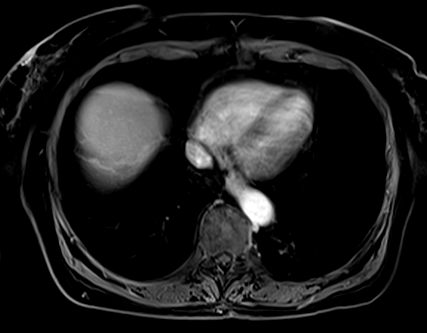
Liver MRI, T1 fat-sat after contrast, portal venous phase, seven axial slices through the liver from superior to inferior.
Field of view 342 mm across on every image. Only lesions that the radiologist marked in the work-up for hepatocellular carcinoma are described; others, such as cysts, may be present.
1.
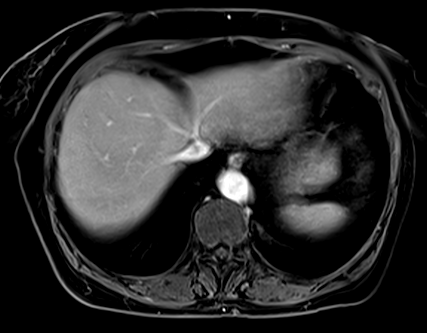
2.
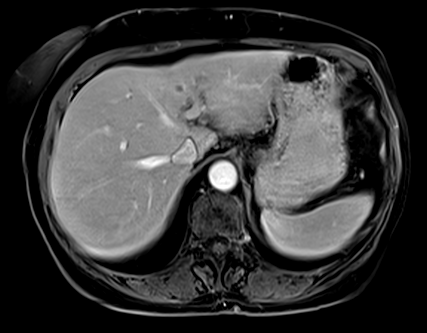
3.
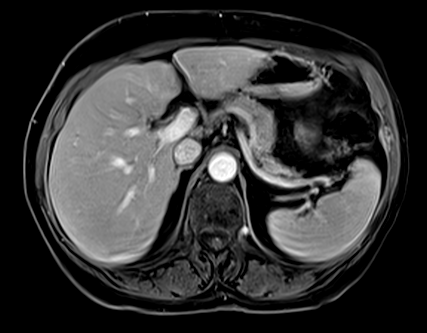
4.
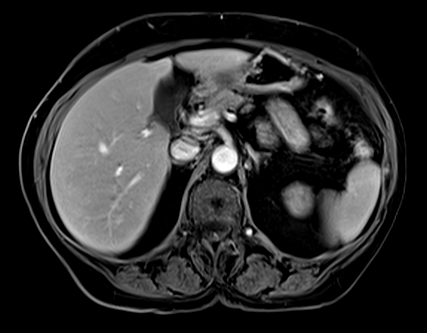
5.
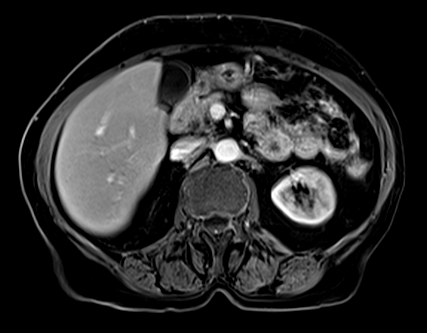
6.
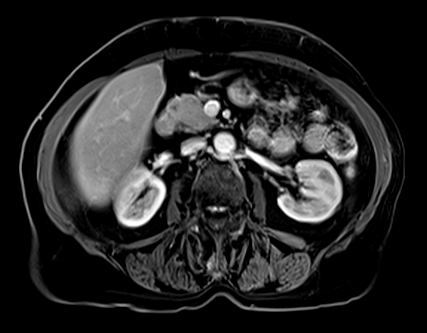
7.
Conclusion: This patient had no HCC. The liver is cirrhotic.